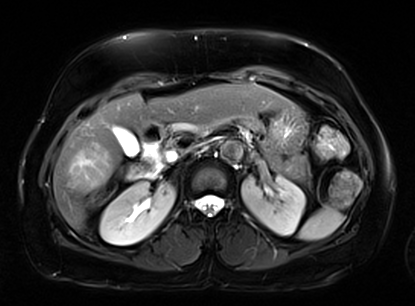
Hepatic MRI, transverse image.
Fat-suppressed T2.
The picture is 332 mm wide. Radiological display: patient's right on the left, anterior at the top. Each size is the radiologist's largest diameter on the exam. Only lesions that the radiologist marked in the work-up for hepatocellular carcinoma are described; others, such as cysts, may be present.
This image shows a 4.7 cm lesion in segment V. It is brighter than the liver on T2.
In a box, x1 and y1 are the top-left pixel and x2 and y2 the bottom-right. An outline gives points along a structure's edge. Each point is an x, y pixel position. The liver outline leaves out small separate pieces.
Outline of the lesion: 90,144 97,144 107,152 111,162 111,174 108,180 102,186 85,192 78,189 74,185 70,177 70,167 71,161 76,153. Reading of the full exam: LI-RADS LR-5. Tissue diagnosis: well differentiated HCC.
The liver lies within x1=53 y1=85 x2=300 y2=236.